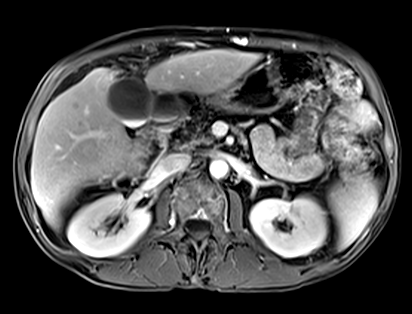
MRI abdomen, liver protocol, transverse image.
T1 fat-sat after contrast, delayed phase.
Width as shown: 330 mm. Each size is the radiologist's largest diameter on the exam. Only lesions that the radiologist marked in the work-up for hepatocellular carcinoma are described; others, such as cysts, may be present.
- Findings: There is a 15 mm segment V nodule. It shows no washout in the delayed phase and shows no capsule. This slice passes off its center.
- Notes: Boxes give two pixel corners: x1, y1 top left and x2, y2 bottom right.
- Position: The nodule lies within x1=104 y1=132 x2=111 y2=143.
- Impression: With all sequences, the radiologist's category is LR-4, probably HCC. Tissue diagnosis: moderately differentiated HCC.